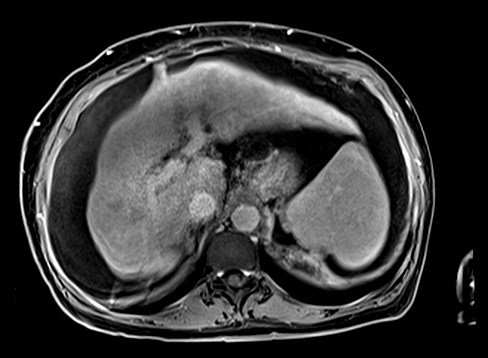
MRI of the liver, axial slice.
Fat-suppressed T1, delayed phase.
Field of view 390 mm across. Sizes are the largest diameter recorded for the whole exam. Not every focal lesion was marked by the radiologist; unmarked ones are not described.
{"findings": "There is an observation of 15 mm in segment 6. It shows washout in the delayed phase. This slice passes off its center. An 18 mm observation in segment 3 is seen. It is about isointense to the liver in the delayed phase. This slice passes off its center. Washout in the delayed phase was recorded for this lesion and is subtle at most on this image.", "impression": "Whole exam. The observation in segment 6: LR-5, HCC by imaging. The observation in segment 3: LR-5, HCC by imaging."}